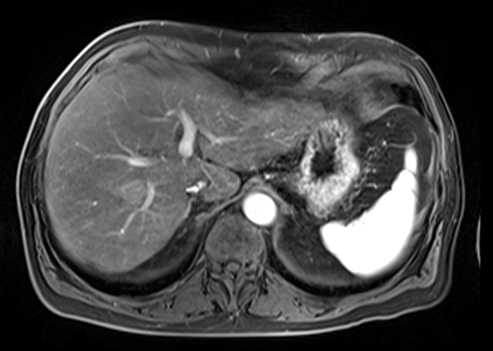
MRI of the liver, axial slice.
T1 fat-sat after contrast, arterial phase.
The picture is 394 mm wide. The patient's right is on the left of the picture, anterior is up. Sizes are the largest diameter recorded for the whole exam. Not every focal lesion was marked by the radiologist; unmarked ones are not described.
There is a 30 mm segment VII mass. It shows arterial phase hyperenhancement. It is cut away from its widest part here. Reading of the full exam: LR-5 (definitely HCC). Tissue diagnosis: poorly differentiated HCC.